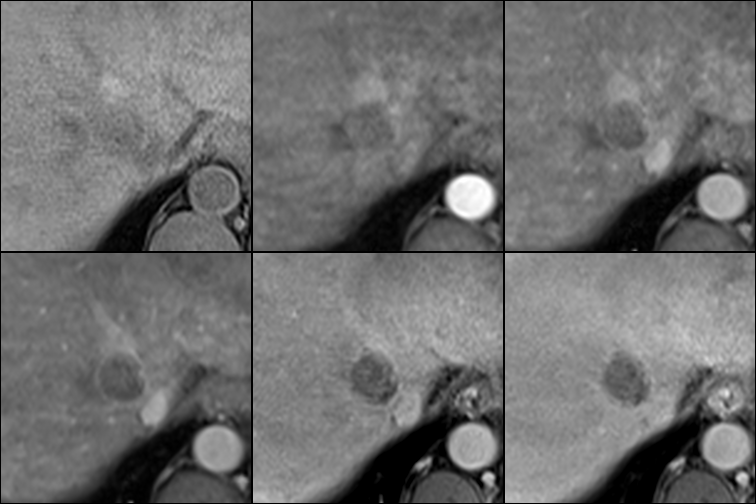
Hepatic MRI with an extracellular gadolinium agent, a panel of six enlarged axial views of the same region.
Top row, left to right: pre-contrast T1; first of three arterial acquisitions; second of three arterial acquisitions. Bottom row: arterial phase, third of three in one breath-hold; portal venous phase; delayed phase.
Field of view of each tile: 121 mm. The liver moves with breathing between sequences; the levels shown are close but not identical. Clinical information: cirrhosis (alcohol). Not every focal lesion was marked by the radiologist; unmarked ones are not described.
FINDINGS: This image shows a nodule of 28 mm in segment 8. It has low signal on pre-contrast T1. It is darker than the liver in the arterial phase. It is darker than the liver in the portal venous phase. It is darker than the liver in the delayed phase. An enhancing capsule was recorded for this lesion. Arterial phase hyperenhancement was recorded for this lesion but is not obvious on these views.
Conclusion: Nodule of 28 mm in segment 8. Further features on the exam: necrosis. LI-RADS category LR-5 (definitely HCC). Biopsy showed hepatocellular carcinoma. Another marked finding is a nodule of 24 mm in segment 8 (LR-5, biopsy-proven HCC).